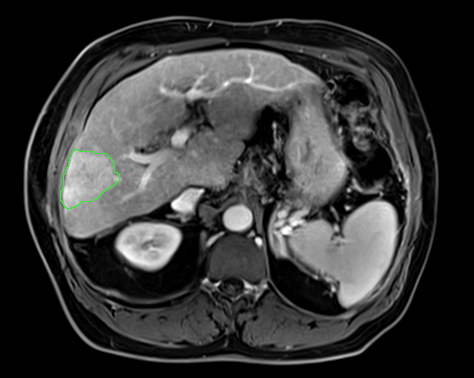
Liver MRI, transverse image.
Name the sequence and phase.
Fat-suppressed T1, portal venous phase.
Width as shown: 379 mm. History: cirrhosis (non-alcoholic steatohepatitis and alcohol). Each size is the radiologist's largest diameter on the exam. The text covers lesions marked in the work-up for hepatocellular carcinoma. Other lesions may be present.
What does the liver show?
Lesion of 6.3 cm in segments V, VI, VII and VIII. It remains hyperintense to the liver in the portal venous phase without washout and has no enhancing capsule.
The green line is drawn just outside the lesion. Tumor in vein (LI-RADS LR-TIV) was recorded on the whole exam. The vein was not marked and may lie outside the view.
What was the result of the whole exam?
Biopsy showed hepatocellular carcinoma.